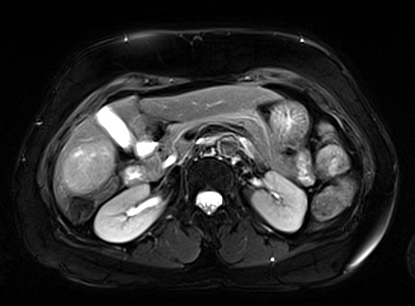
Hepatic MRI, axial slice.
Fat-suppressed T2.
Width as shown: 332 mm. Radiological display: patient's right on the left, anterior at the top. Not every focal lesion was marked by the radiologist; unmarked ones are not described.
Description: This image shows a 47 mm segment V mass. It is mildly hyperintense on T2.
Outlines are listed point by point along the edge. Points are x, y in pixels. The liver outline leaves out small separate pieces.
IMPRESSION: On the whole exam it was read as LR-5 (definitely HCC). Tissue diagnosis: well differentiated HCC.
Liver outline: 222,86 260,86 274,92 283,99 259,103 252,109 221,111 208,116 192,117 190,119 169,119 163,116 157,117 138,110 137,112 142,122 143,131 137,134 121,113 115,107 111,106 115,101 122,100 130,95 135,95 136,100 139,102 143,98 153,98 155,100 159,98 178,98 190,92 208,88 220,88. Another part of it: 85,121 93,121 102,129 113,146 116,161 114,163 113,172 96,189 81,196 69,196 67,201 67,208 69,210 68,217 61,209 54,194 54,171 65,144 74,131.